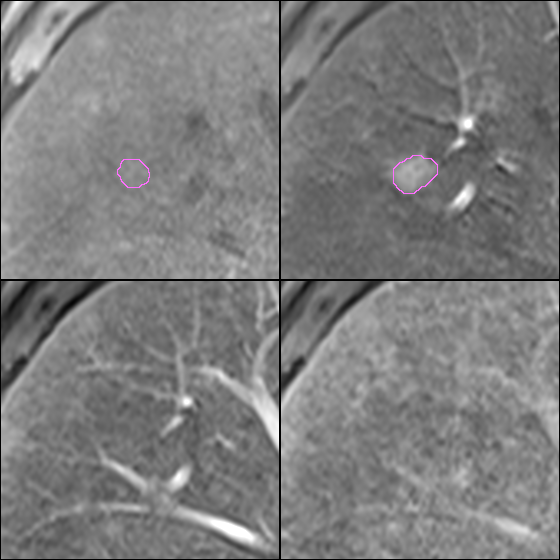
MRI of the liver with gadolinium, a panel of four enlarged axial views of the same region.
Tiles from left to right. Upper row: pre-contrast T1; arterial phase. Lower row: portal venous phase; delayed phase.
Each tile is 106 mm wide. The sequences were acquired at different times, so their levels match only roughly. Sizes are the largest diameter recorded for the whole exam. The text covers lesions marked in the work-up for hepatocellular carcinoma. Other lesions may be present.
There is a 17 mm lesion in segment 8. It is slightly brighter than the liver on pre-contrast T1. It shows arterial phase hyperenhancement. It has no correlate in the portal venous phase or in the delayed phase.
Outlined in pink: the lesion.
LR-3 (intermediate probability of malignancy). Recorded as a presumed dysplastic nodule; not diagnosed as HCC.